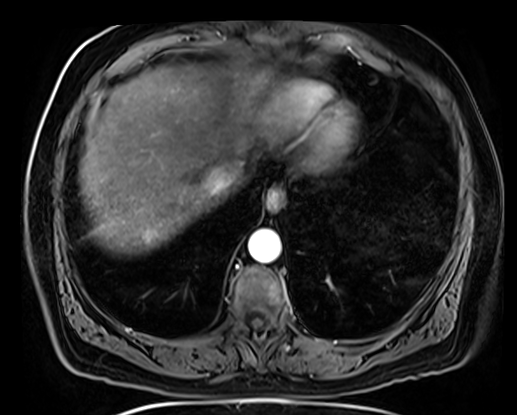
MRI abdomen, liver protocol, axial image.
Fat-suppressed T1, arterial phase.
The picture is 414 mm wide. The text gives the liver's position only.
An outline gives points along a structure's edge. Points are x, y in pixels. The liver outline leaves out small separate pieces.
The liver's border passes through (197, 67) (270, 71) (275, 74) (283, 75) (286, 81) (287, 91) (278, 107) (278, 110) (268, 121) (264, 135) (251, 153) (248, 161) (229, 178) (228, 190) (222, 201) (204, 211) (174, 234) (158, 243) (145, 249) (135, 251) (118, 249) (109, 244) (99, 233) (90, 215) (86, 199) (84, 187) (85, 164) (89, 139) (96, 119) (113, 93) (128, 82) (163, 69).